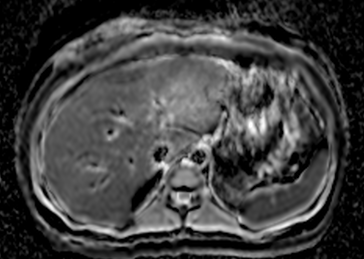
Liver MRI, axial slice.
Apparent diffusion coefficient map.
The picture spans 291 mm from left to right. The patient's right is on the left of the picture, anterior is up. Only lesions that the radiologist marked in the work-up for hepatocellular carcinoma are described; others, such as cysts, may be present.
No hepatocellular carcinoma was diagnosed in this patient. No cirrhosis was recorded.